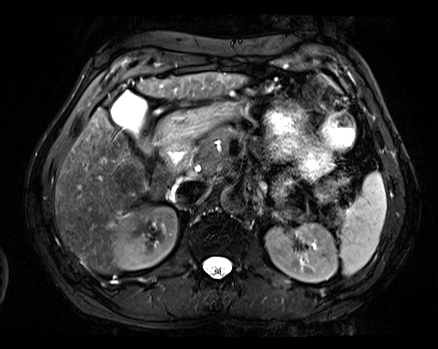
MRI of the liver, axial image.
Fat-suppressed T2.
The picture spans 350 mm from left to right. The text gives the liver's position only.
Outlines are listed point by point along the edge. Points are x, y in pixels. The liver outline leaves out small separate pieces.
The liver's border passes through 98,110 103,110 107,123 126,145 129,154 141,165 145,173 145,184 141,190 142,197 135,200 131,199 117,212 109,235 106,260 98,263 91,262 75,248 63,232 59,215 59,187 65,164 69,159 78,138. Another part of it: 206,76 234,77 239,81 233,86 199,96 155,95 145,91 141,87 145,82 167,82.